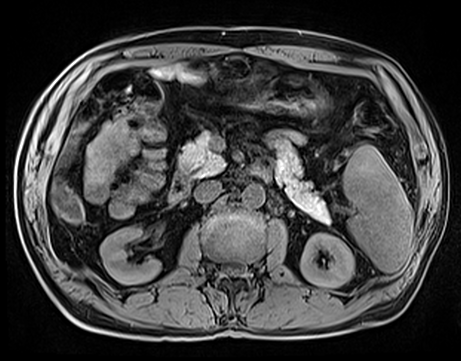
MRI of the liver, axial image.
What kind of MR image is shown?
Pre-contrast T1 with fat suppression.
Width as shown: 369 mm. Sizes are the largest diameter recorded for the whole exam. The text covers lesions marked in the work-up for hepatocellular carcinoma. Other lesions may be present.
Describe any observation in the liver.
A 23 mm segment 6 lesion is seen. It has low signal on pre-contrast T1.
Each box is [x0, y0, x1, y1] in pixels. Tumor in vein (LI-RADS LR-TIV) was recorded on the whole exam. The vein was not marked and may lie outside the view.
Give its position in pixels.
The lesion lies within [84, 180, 109, 203].
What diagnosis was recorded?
Recorded diagnosis: HCC.